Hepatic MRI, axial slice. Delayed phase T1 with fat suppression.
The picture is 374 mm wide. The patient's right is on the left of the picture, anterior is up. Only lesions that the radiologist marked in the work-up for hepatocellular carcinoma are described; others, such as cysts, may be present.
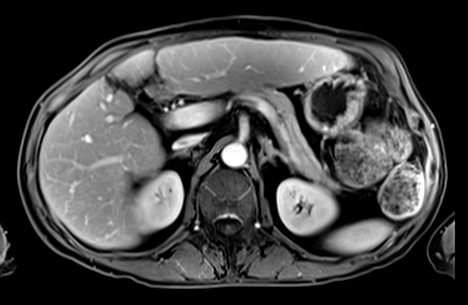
There is a 2.6 cm nodule in segment 3. It is darker than the liver in the delayed phase (washout). This slice passes off its center. The radiologist also recorded an enhancing capsule in the delayed phase.
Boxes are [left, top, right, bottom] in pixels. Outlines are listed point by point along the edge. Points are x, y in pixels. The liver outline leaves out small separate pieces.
Position of the nodule: [148, 78, 175, 100]. On the whole exam it was read as LR-5 (definitely HCC). Biopsy: poorly differentiated hepatocellular carcinoma.
Liver outline: 197,37 283,38 285,40 301,41 315,46 329,47 349,57 350,62 338,70 319,74 315,77 306,77 303,80 298,80 296,82 290,82 274,91 243,95 177,94 173,95 164,103 160,101 151,101 143,91 143,82 139,82 132,90 135,108 140,118 147,123 150,131 159,141 163,150 163,159 137,182 138,217 141,226 147,234 147,243 133,248 114,248 92,245 83,239 77,238 62,227 51,216 47,203 41,193 38,151 43,141 47,123 60,108 67,105 81,90 113,66 118,65 120,62 139,53 156,50 175,41.